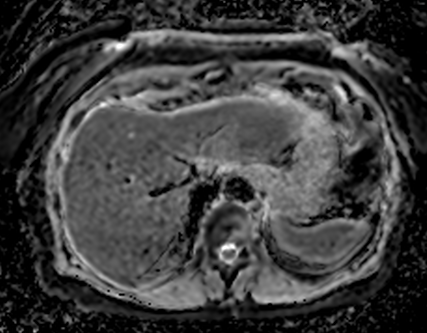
MRI abdomen, liver protocol, axial image.
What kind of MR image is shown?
Apparent diffusion coefficient map.
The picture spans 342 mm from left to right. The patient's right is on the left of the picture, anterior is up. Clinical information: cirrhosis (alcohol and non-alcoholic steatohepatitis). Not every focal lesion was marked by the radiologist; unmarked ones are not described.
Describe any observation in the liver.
No hepatocellular carcinoma was diagnosed in this patient.